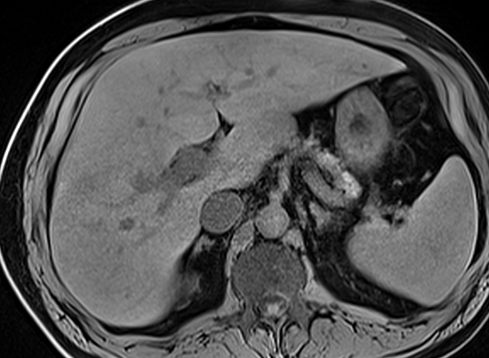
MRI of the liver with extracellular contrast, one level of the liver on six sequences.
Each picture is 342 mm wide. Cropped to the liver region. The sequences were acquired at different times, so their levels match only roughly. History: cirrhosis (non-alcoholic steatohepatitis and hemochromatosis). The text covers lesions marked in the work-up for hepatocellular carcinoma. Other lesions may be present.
1. Fat-suppressed T1 before contrast.
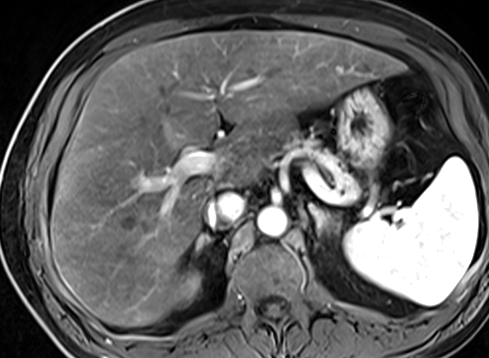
2. Fat-suppressed T1, arterial phase.
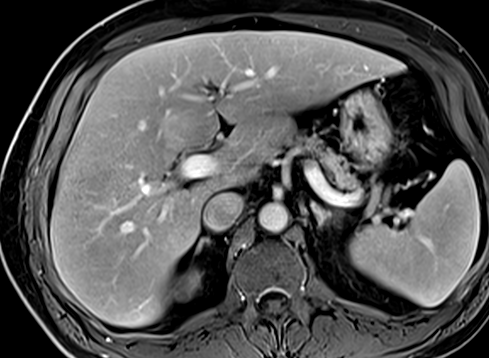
3. Portal venous phase T1 with fat suppression.
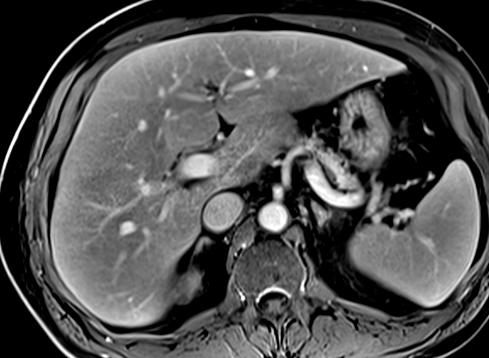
4. Delayed phase T1 with fat suppression.
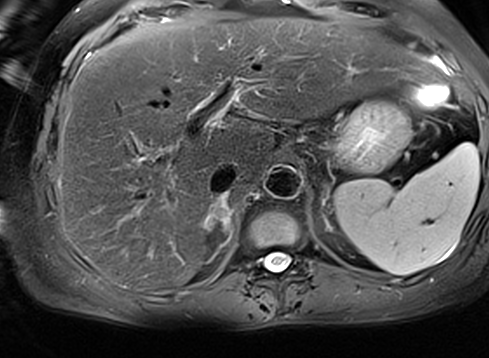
5. T2 with fat suppression.
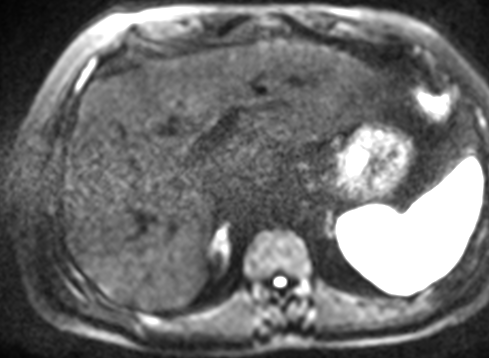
6. DWI at high b-value (b = 800).
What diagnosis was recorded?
No hepatocellular carcinoma was diagnosed in this patient.